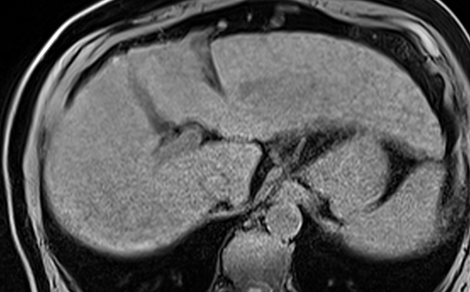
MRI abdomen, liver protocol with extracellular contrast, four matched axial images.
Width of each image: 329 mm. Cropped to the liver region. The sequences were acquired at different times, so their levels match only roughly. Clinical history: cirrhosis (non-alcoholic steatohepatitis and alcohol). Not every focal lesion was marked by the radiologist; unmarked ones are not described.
Image 1 of 4: Pre-contrast T1 with fat suppression.
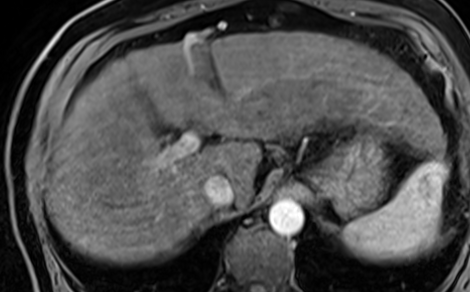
Image 2 of 4: Arterial phase T1 with fat suppression.
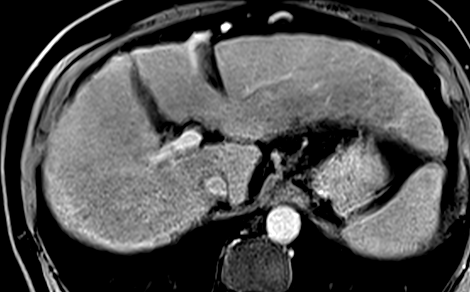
Image 3 of 4: T1 fat-sat after contrast, portal venous phase.
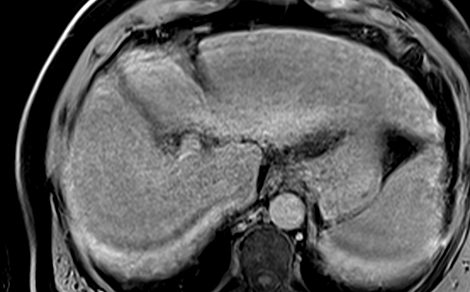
Image 4 of 4: T1 fat-sat after contrast, delayed phase.
Summary: This patient had no HCC.